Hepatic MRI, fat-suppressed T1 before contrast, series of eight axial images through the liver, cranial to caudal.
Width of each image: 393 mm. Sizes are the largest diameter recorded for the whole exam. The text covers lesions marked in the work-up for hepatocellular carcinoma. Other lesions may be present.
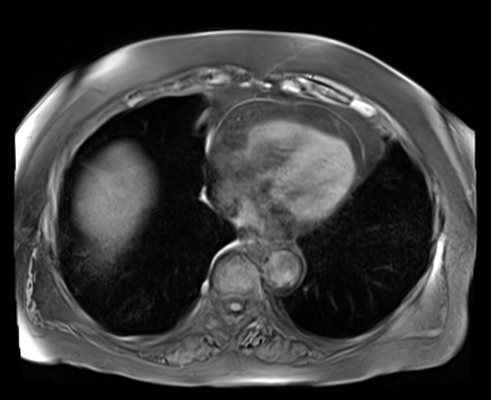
(1/8)
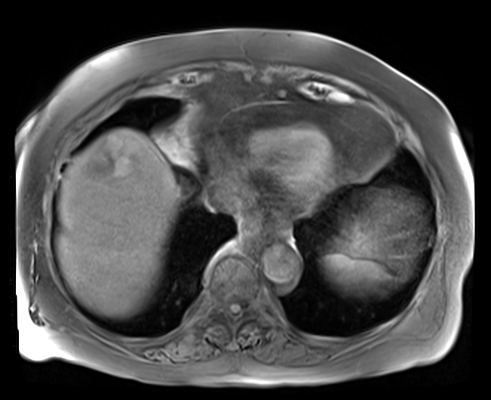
(2/8) A lesion of 57 mm in segment 8 has nearly the same signal as the liver on pre-contrast T1.
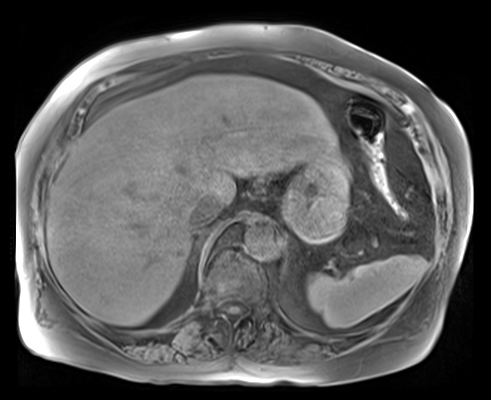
(3/8) A lesion of 12 mm in segment 6 can be seen on pre-contrast T1.
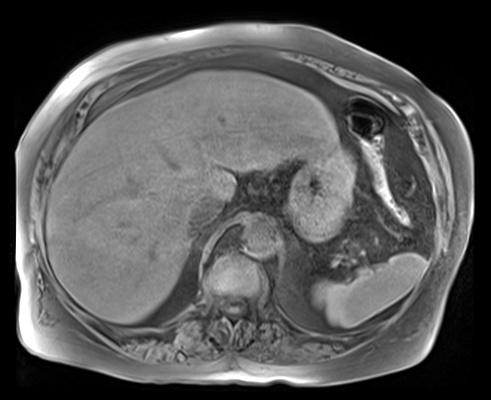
(4/8) A lesion of 13 mm in segment 8 can be seen on pre-contrast T1.
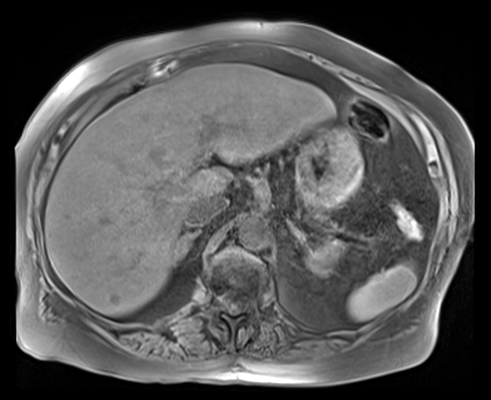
(5/8) A lesion of 16 mm in segment 7 is visible on pre-contrast T1.
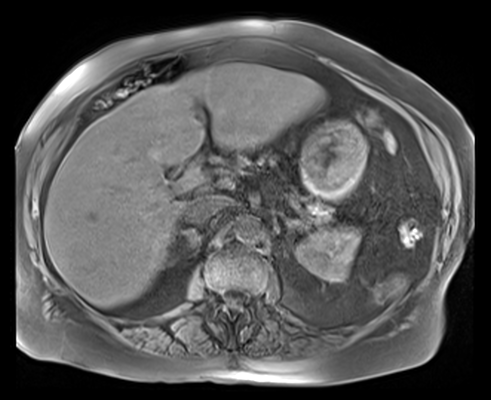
(6/8)
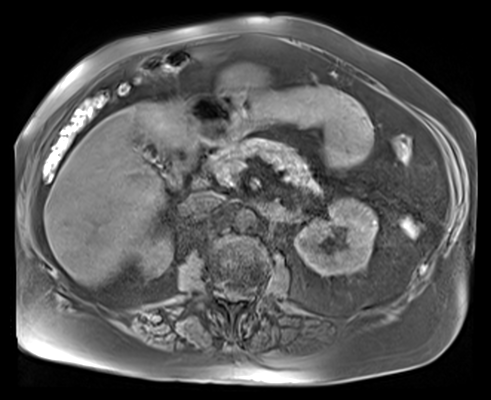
(7/8)
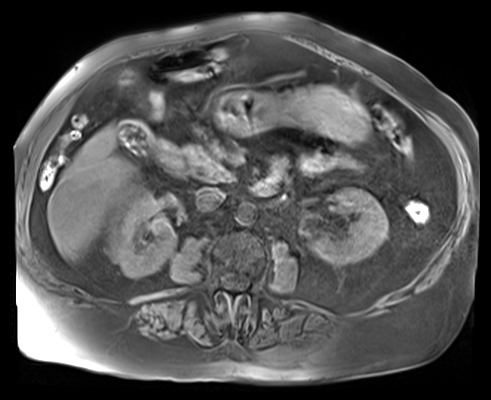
(8/8)
{"impression": "Marked on the whole exam (four): 57 mm segment 8 lesion, LR-5, HCC by imaging; lesion of 13 mm in segment 8, LR-5, HCC by imaging; 16 mm segment 7 lesion, LR-5, HCC by imaging; 12 mm lesion in segment 6, LR-5, HCC by imaging. Recorded pattern: multiple tumors; Barcelona criteria: beyond early stage. Known cirrhosis. The radiologist recorded mild cirrhotic distortion."}